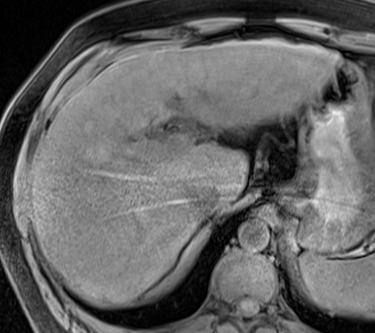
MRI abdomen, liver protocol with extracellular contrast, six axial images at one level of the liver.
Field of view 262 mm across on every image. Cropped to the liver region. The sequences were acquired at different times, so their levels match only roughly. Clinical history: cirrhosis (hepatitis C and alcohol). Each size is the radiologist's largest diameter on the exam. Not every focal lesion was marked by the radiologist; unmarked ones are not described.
Image 1: Pre-contrast T1 with fat suppression. An 11 mm segment 6 nodule is about isointense to the liver on pre-contrast T1.
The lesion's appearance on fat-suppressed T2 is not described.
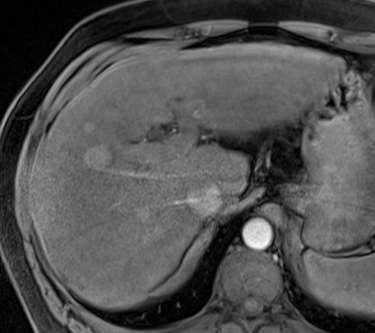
Image 2: Fat-suppressed T1, arterial phase. The nodule in segment 6 shows arterial phase hyperenhancement.
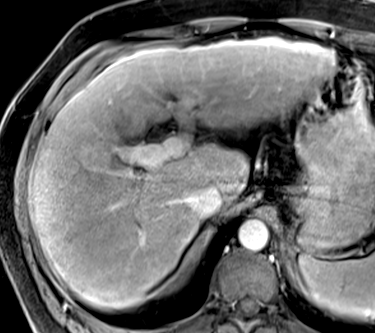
Image 3: Portal venous phase T1 with fat suppression. The nodule in segment 6 cannot be told from the liver in the portal venous phase.
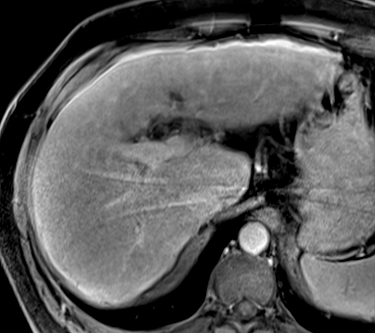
Image 4: Delayed phase T1 with fat suppression. The nodule in segment 6 is not visible in the delayed phase.
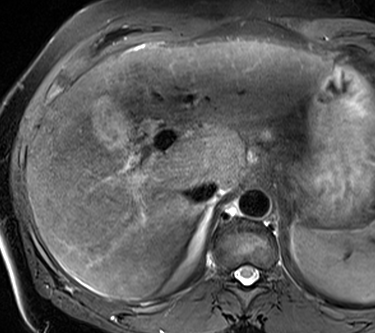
Image 5: T2 with fat suppression.
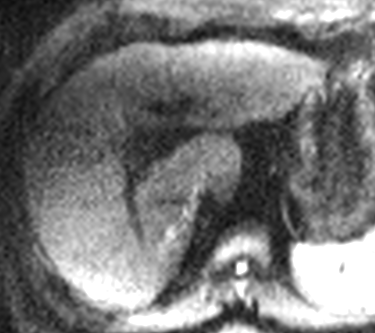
Image 6: DWI at high b-value (b = 600). The nodule in segment 6 is not visible on high b-value diffusion.
IMPRESSION: 11 mm nodule in segment 6. Major LI-RADS features recorded: arterial phase hyperenhancement. LR-3, intermediate probability of malignancy. The radiologist's working diagnosis was a dysplastic nodule. Also in view: a segment 8 nodule (LR-5, HCC by imaging). A further segment 5 nodule is also in view (LR-3, presumed dysplastic nodule).